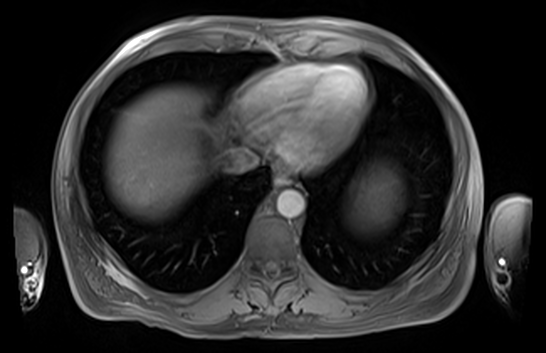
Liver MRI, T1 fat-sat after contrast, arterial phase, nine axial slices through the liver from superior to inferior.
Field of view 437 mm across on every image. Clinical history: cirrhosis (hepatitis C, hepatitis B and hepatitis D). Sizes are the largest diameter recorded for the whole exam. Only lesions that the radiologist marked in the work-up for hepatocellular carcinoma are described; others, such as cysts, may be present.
(1/9)
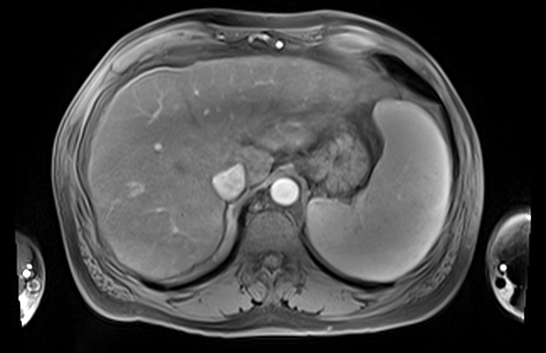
(2/9) A 1.8 cm segment VII nodule enhances more than the liver in the arterial phase.
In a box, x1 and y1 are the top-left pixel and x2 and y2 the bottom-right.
Position of the 18 mm nodule in segment VII: x1=123 y1=182 x2=144 y2=197.
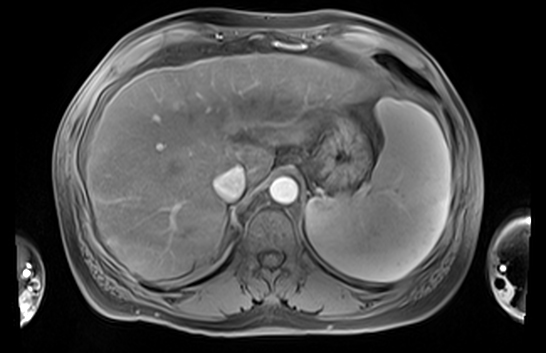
(3/9) A 1.3 cm segment VII nodule enhances more than the liver in the arterial phase. Bounding box of the 13 mm nodule in segment VII: x1=108 y1=235 x2=118 y2=246. A 1.2 cm nodule in segment IV is hyperintense in the arterial phase. The nodule in segment IV lies within x1=175 y1=103 x2=185 y2=112.
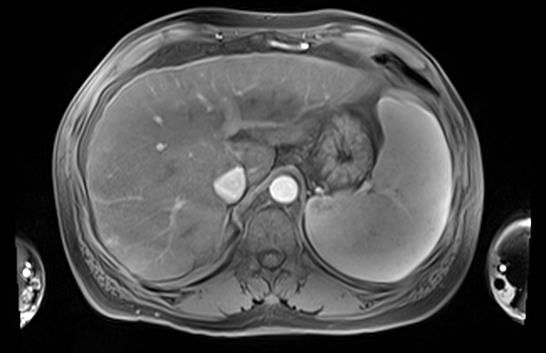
(4/9) The 13 mm nodule in segment VII is seen again. The 13 mm nodule in segment VII lies within x1=106 y1=234 x2=120 y2=246. The nodule in segment IV is seen again. The nodule in segment IV lies within x1=175 y1=103 x2=184 y2=112.
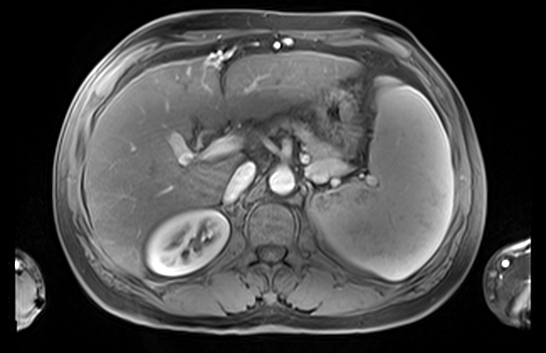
(5/9)
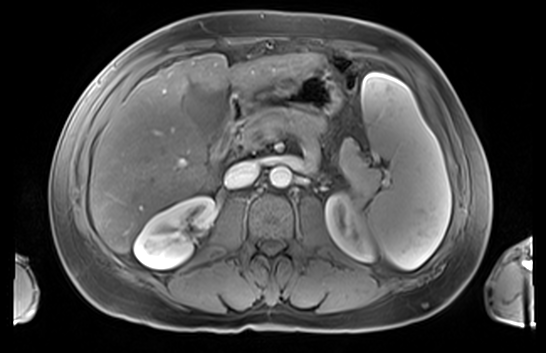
(6/9)
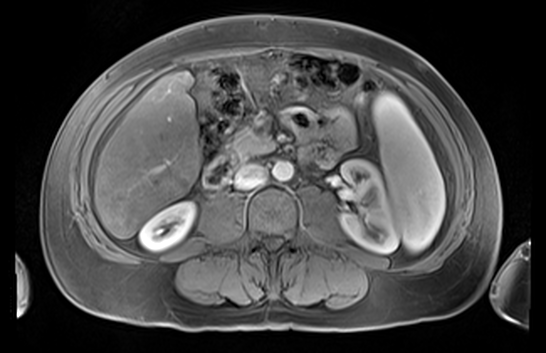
(7/9)
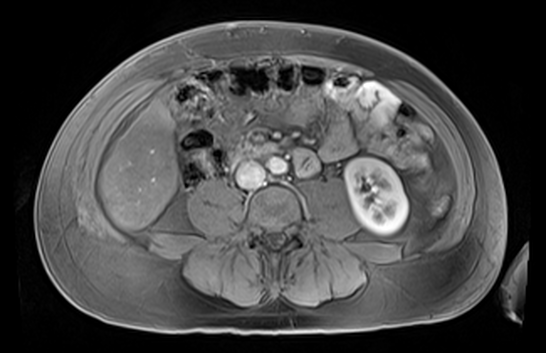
(8/9)
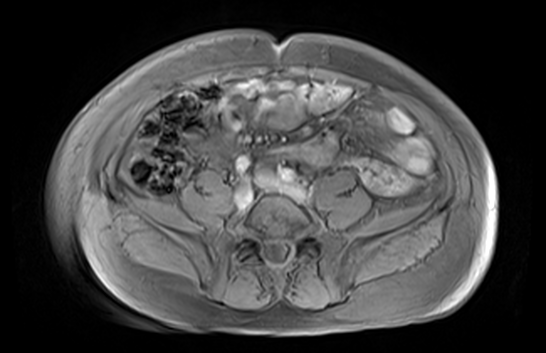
(9/9)
Marked on the whole exam (three): nodule of 1.3 cm in segment VII, LR-5, HCC by imaging; 1.2 cm nodule in segment IV, LR-5, HCC by imaging; nodule of 1.8 cm in segment VII, LR-5, HCC by imaging. Recorded pattern: multiple tumors; Barcelona criteria: early stage. The radiologist recorded moderate cirrhotic distortion and a nodular contour.